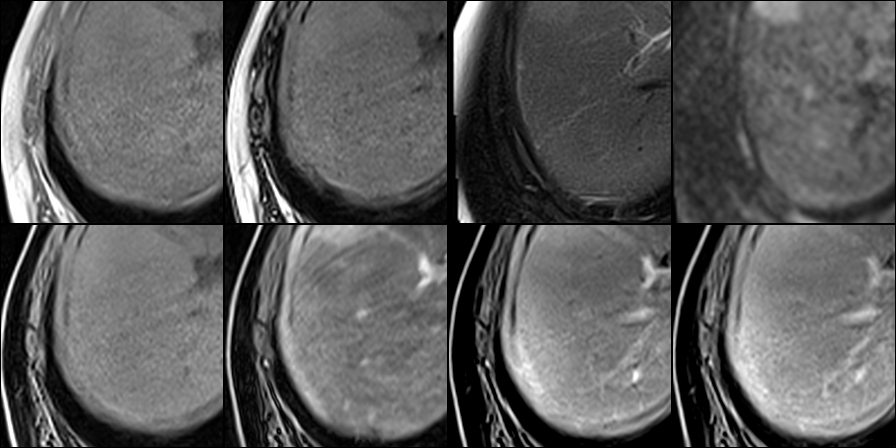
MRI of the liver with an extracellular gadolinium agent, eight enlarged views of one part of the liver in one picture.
Top row, left to right: in-phase T1; opposed-phase T1; fat-suppressed T2; high-b DWI. Bottom row: pre-contrast T1; arterial phase; portal venous phase; delayed phase.
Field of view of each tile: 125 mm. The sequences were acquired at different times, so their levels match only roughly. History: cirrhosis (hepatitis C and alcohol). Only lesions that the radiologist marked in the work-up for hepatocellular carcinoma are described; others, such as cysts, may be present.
Reading: This image shows a 9 mm segment 8 observation. It is hyperintense on high b-value diffusion. It enhances more than the liver in the arterial phase. It has nearly the same signal as the liver in the portal venous phase and has no enhancing capsule. It is not visible on T2, on pre-contrast T1 or in the delayed phase. Washout in the portal venous phase was recorded for this lesion and is subtle at most on these views.
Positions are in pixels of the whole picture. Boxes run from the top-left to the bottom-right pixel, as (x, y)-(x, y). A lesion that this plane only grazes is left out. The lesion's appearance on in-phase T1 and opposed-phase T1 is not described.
Position of the observation on the portal venous phase tile: (579, 308)-(591, 321).
Summary: 9 mm segment 8 observation. Major LI-RADS features recorded: arterial phase hyperenhancement and washout. LR-4 (probably HCC). The radiologist's working diagnosis was a dysplastic nodule.